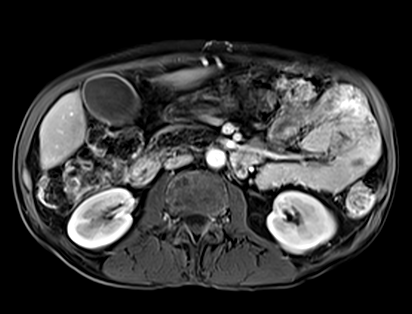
MRI abdomen, liver protocol, axial image.
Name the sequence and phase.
Portal venous phase T1 with fat suppression.
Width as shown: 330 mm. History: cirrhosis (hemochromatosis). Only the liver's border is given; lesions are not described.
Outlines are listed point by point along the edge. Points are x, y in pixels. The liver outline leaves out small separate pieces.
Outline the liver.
The outline of the liver runs through 68,90 78,90 80,92 83,114 82,136 79,144 67,156 45,166 41,166 38,123 43,112 49,105. A separate part of the liver in this plane: 196,68 208,68 209,72 202,79 191,85 166,85 161,83 159,80 171,72 188,71.